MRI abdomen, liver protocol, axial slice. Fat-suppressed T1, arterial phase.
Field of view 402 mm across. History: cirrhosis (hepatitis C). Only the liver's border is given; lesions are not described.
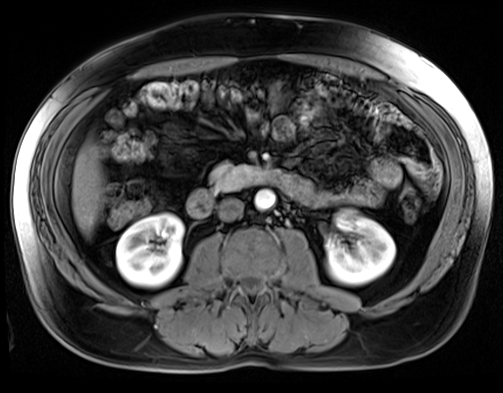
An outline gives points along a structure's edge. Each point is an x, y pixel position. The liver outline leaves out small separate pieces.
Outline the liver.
The liver's border passes through (87, 145) (93, 145) (97, 154) (103, 194) (102, 206) (97, 221) (88, 231) (80, 223) (75, 208) (75, 173) (79, 153).